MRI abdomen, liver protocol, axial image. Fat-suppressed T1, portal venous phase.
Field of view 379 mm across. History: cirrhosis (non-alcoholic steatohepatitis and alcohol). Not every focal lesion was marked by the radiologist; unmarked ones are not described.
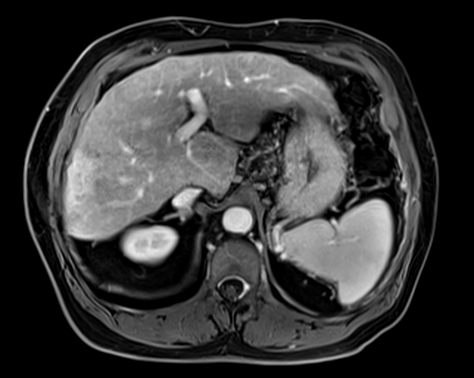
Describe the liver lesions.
A 63 mm observation in segments V, VI, VII and VIII is seen. It remains hyperintense to the liver in the portal venous phase without washout and has no enhancing capsule. It is cut away from its widest part here.
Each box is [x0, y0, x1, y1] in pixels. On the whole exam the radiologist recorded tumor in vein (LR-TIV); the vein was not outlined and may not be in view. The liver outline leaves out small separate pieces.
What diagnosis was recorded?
Biopsy: hepatocellular carcinoma.
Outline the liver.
The liver lies within [66, 56, 317, 235].